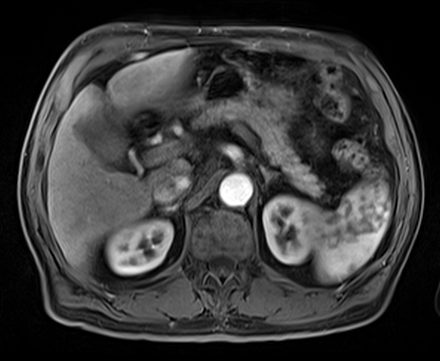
Liver MRI, transverse image.
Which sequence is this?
T1 fat-sat after contrast, arterial phase.
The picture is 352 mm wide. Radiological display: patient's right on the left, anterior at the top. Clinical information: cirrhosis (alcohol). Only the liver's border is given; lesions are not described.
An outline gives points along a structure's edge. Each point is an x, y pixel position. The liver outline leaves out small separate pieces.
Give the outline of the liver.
The liver's border passes through 89,87 92,87 95,93 95,107 79,117 74,125 74,134 89,149 97,168 103,174 114,178 135,179 139,182 154,173 159,173 162,170 177,164 182,163 185,169 182,171 169,171 147,190 147,211 142,214 131,215 117,224 100,231 92,240 92,246 85,258 79,261 70,261 62,249 50,222 50,173 53,166 57,138 63,123. Another part of it: 186,51 188,52 181,67 171,80 151,92 141,93 132,98 115,102 109,85 117,75 135,66 150,63 159,57 167,56 169,54 184,53.